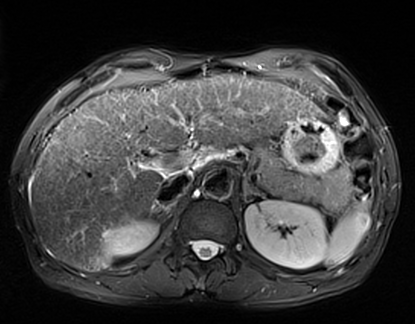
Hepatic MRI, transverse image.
T2 fat-sat.
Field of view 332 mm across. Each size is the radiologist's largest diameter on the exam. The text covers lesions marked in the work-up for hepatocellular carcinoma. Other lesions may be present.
There is a 22 mm segment 5 nodule. It is slightly brighter than the liver on T2. It is cut away from its widest part here.
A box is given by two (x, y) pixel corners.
The nodule lies within (71, 130)-(85, 145). On the whole exam it was read as LR-5, definitely HCC. Tissue diagnosis: poorly differentiated HCC.